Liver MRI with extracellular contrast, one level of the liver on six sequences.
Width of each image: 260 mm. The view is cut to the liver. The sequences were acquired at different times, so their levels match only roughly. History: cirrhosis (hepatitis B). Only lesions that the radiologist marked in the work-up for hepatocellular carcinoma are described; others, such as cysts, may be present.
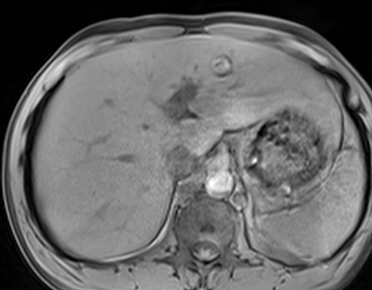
Image 1 of 6: Fat-suppressed T1 before contrast. A lesion of 18 mm in segment 2 is about isointense to the liver on pre-contrast T1.
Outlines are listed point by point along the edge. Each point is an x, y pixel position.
The outline of the lesion in segment 2 runs through (219, 53) (227, 55) (232, 63) (232, 71) (226, 76) (218, 76) (211, 69) (213, 57).
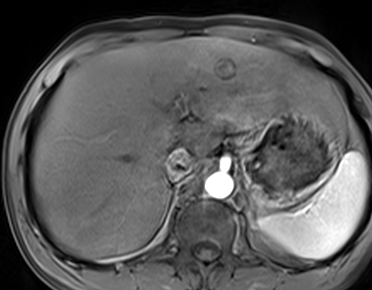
Image 2 of 6: T1 fat-sat after contrast, arterial phase. The lesion in segment 2 is about isointense to the liver in the arterial phase. The outline of the lesion in segment 2 runs through (221, 58) (230, 58) (234, 62) (236, 72) (233, 77) (223, 79) (215, 74) (215, 63).
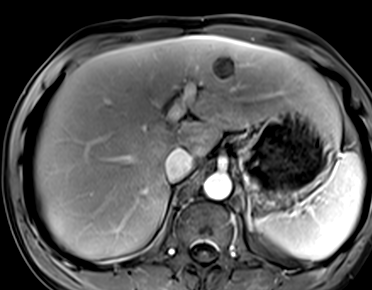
Image 3 of 6: T1 fat-sat after contrast, portal venous phase. The lesion in segment 2 shows washout in the portal venous phase. The outline of the lesion in segment 2 runs through (219, 56) (231, 56) (235, 62) (235, 75) (224, 81) (221, 81) (216, 77) (212, 70) (212, 62).
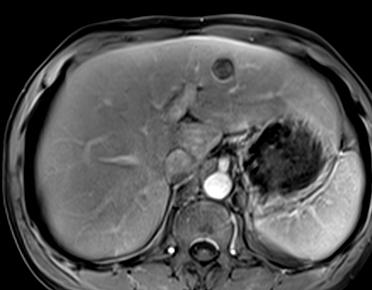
Image 4 of 6: Fat-suppressed T1, delayed phase. The lesion in segment 2 washes out in the delayed phase. Outline of the lesion in segment 2: (220, 57) (229, 58) (235, 67) (235, 72) (231, 78) (226, 81) (219, 81) (212, 76) (210, 66) (216, 58).
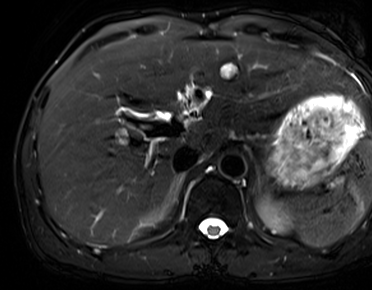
Image 5 of 6: T2 fat-sat. The lesion in segment 2 is hyperintense on T2. The outline of the lesion in segment 2 runs through (226, 61) (232, 61) (239, 67) (239, 75) (234, 80) (225, 80) (220, 76) (221, 63).
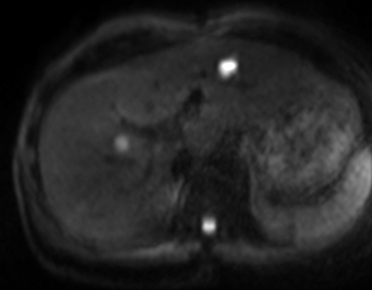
Image 6 of 6: Diffusion-weighted, high b-value (b = 600 s/mm²). The lesion in segment 2 is markedly hyperintense on high b-value diffusion. Outline of the lesion in segment 2: (221, 56) (232, 56) (238, 63) (236, 73) (228, 79) (225, 79) (215, 67) (217, 59).
Reading: The radiologist also recorded an enhancing capsule. Arterial phase hyperenhancement was recorded for this lesion but is not obvious on these images.
Summary: 18 mm lesion in segment 2. Also recorded: blood products in the lesion and necrosis. LI-RADS LR-5. HCC by imaging criteria. Another marked finding is a lesion of 14 mm in segment 5 (LR-5, HCC by imaging).